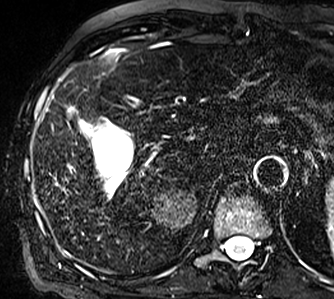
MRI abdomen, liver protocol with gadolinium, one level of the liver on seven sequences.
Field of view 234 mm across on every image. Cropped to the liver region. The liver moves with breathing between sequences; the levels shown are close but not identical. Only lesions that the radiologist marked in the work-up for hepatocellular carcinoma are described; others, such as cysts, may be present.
Image 1: T2 with fat suppression.
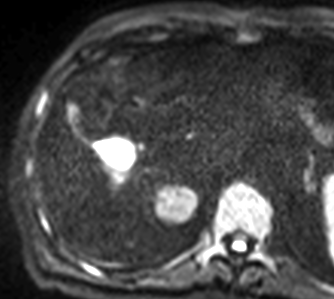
Image 2: DWI at high b-value (b = 600 s/mm²).
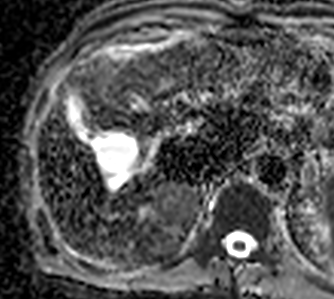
Image 3: Apparent diffusion coefficient map. A 35 mm lesion in segment 7 is bright on the ADC map.
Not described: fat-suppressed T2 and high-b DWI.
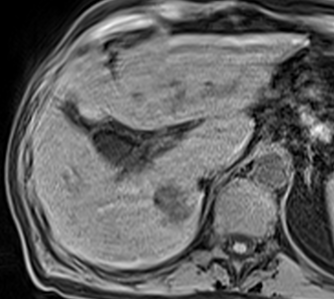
Image 4: Unenhanced T1 fat-sat. The lesion is hypointense on pre-contrast T1.
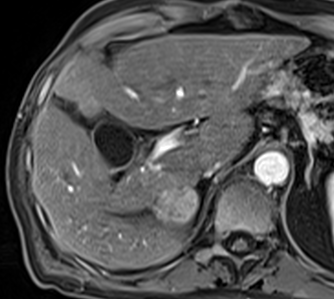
Image 5: Arterial phase T1 with fat suppression. The lesion shows arterial phase hyperenhancement.
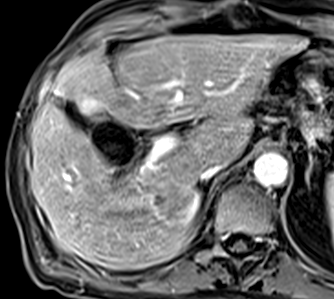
Image 6: Portal venous phase T1 with fat suppression. The lesion shows washout in the portal venous phase and is bordered by an enhancing capsule.
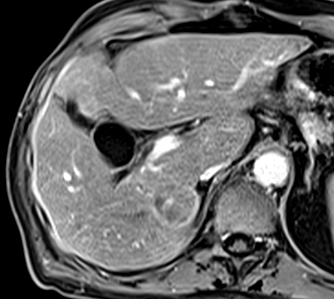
Image 7: Delayed phase T1 with fat suppression. The lesion washes out in the delayed phase and is bordered by an enhancing capsule.
Conclusion: Lesion of 35 mm in segment 7. Major LI-RADS features recorded: arterial phase hyperenhancement, washout and an enhancing capsule. Further features on the exam: fat in the lesion. LR-5 (definitely HCC). Biopsy: well differentiated hepatocellular carcinoma.